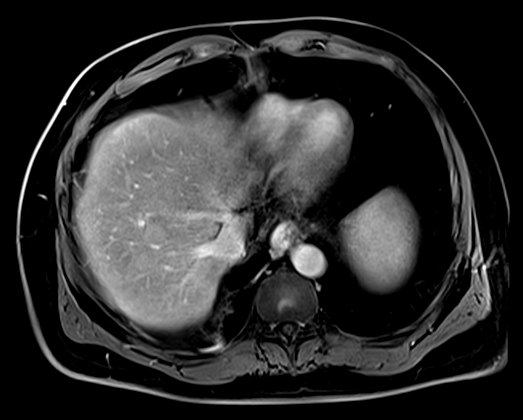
Hepatic MRI, axial slice.
Fat-suppressed T1, portal venous phase.
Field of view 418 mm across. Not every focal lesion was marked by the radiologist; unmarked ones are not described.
There is a lesion of 26 mm in segment VIII. It does not wash out in the portal venous phase and has no enhancing capsule. This slice passes off its center.
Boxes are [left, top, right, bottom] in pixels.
Bounding box of the lesion: [145, 225, 164, 243]. Reading of the full exam: LR-3, intermediate probability of malignancy. The radiologist's working diagnosis was a dysplastic nodule.